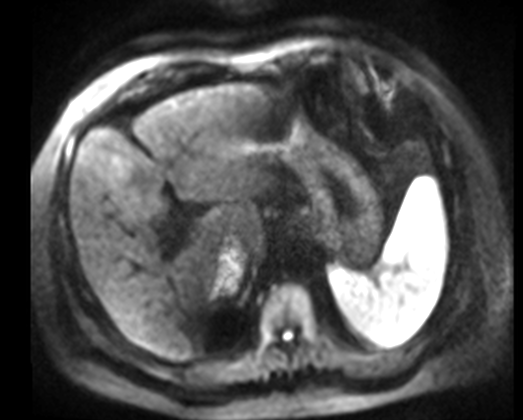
Liver MRI, transverse image.
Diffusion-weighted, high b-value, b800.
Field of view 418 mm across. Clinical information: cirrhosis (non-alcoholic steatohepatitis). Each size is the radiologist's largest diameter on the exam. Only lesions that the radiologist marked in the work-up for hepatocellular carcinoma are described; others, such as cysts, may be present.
32 mm mass in segment IV. It is mildly hyperintense on high b-value diffusion. On the whole exam it was read as LI-RADS LR-5. HCC by imaging criteria.